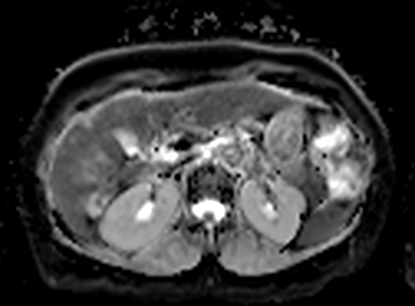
Hepatic MRI, axial slice.
ADC map.
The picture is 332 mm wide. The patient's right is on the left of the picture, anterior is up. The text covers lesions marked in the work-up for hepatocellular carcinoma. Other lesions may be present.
There is a mass of 4.7 cm in segment V. It has a higher ADC than the liver. This slice passes off its center.